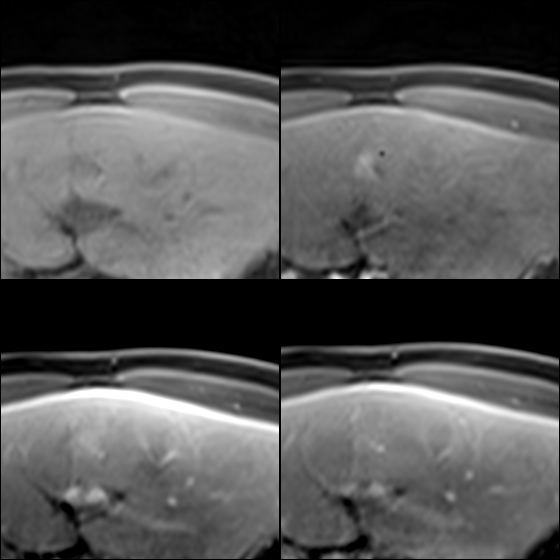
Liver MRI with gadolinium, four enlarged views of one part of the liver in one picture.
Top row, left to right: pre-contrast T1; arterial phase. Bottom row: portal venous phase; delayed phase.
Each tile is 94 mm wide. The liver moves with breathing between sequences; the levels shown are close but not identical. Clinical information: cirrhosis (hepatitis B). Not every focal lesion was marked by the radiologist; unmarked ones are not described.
Reading: A 12 mm lesion in segment II is seen. It is hypointense on pre-contrast T1. It shows arterial phase hyperenhancement. It is brighter than the liver in the portal venous phase and has no enhancing capsule. It is about isointense to the liver in the delayed phase. Washout was recorded for this lesion and is subtle at most on these views.
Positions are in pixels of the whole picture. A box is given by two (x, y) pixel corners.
On the pre-contrast T1 tile, the lesion lies within (77, 155)-(100, 175). On the arterial phase tile, the lesion lies within (356, 152)-(379, 179).
IMPRESSION: 12 mm segment II lesion. Major features: arterial phase hyperenhancement and washout. LR-5 (definitely HCC). HCC by imaging criteria.